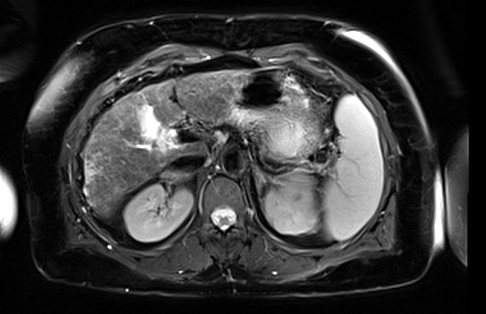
MRI abdomen, liver protocol, axial slice.
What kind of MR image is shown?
T2 with fat suppression.
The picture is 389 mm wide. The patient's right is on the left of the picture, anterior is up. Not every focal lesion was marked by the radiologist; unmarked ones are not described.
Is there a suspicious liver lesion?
There is a lesion of 13 mm in segment 5. It is mildly hyperintense on T2.
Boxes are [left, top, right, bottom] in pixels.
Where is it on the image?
Bounding box of the lesion: [112, 105, 125, 113].
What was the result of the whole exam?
On the whole exam it was read as LR-4 (probably HCC). Biopsy showed well differentiated hepatocellular carcinoma.